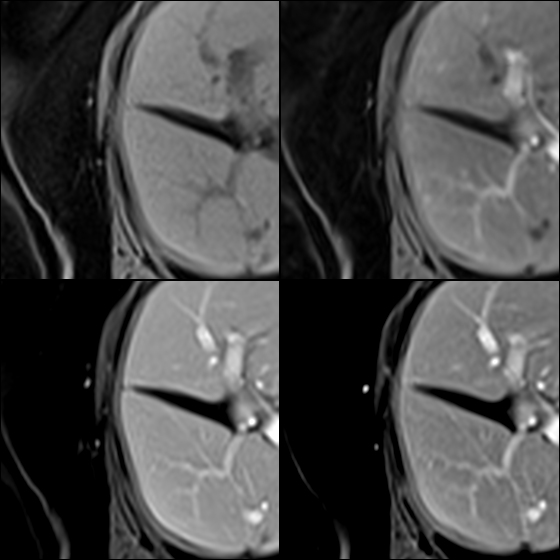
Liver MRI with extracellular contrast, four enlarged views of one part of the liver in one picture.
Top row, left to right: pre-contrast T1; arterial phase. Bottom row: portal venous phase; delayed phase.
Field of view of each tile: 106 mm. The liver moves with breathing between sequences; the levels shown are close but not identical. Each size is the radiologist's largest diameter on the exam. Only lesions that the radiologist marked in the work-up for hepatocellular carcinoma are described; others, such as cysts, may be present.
- Impression: No HCC was found on this exam. Chronic liver disease without cirrhosis.